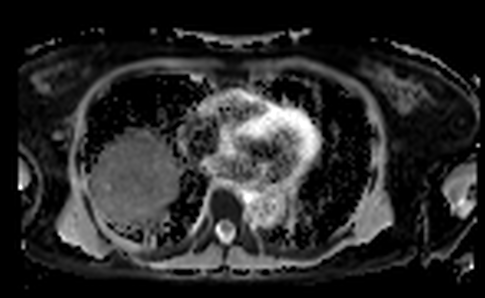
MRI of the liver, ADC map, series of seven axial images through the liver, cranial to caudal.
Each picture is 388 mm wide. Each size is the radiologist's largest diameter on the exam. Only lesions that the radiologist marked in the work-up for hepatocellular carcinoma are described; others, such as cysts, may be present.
Image 1
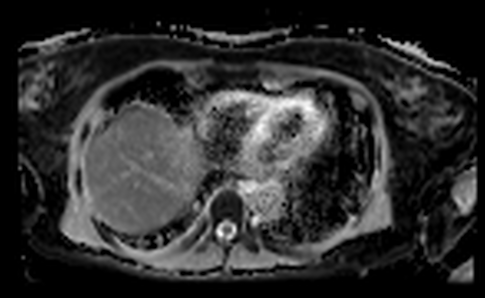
Image 2
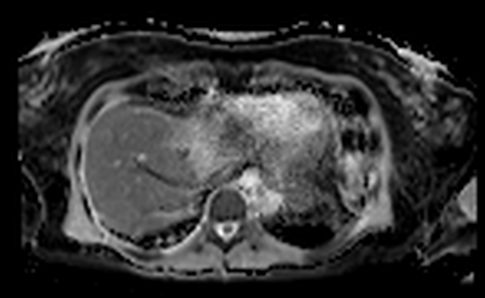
Image 3
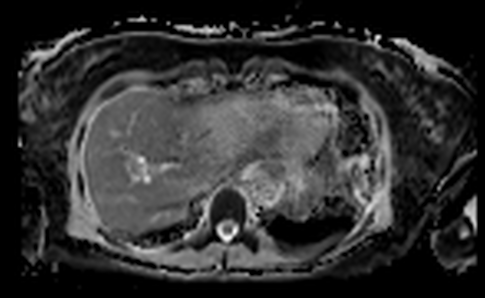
Image 4
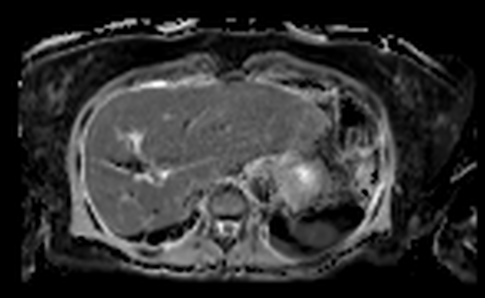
Image 5
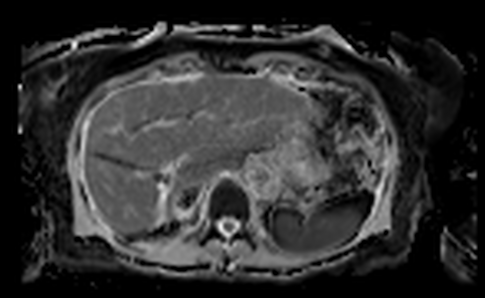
Image 6
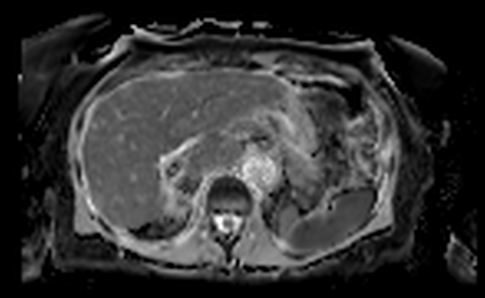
Image 7
This patient had no HCC. No cirrhosis was recorded.